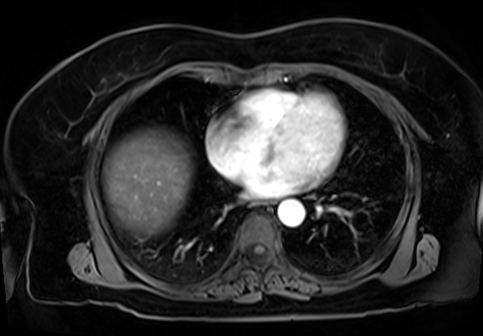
Liver MRI, transverse image.
Fat-suppressed T1, arterial phase.
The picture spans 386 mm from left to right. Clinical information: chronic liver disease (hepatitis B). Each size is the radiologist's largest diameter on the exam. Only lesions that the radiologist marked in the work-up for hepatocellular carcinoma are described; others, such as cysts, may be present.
No hepatocellular carcinoma was diagnosed in this patient.
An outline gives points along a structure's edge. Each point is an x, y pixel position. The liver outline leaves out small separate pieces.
Liver outline: 154,131 168,132 176,137 182,144 190,160 190,181 183,204 175,217 161,230 150,234 141,234 126,228 114,214 106,190 107,169 113,154 126,138 138,133.